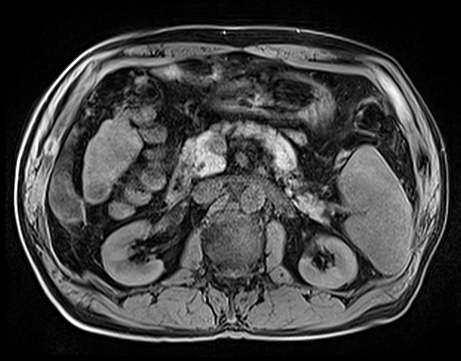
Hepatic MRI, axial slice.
Fat-suppressed T1 before contrast.
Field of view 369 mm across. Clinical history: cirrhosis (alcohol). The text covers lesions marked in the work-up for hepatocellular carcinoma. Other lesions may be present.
Findings: There is a 23 mm segment VI nodule. It is hypointense on pre-contrast T1.
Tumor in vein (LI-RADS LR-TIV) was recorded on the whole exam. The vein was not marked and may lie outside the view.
Summary: Recorded as hepatocellular carcinoma.